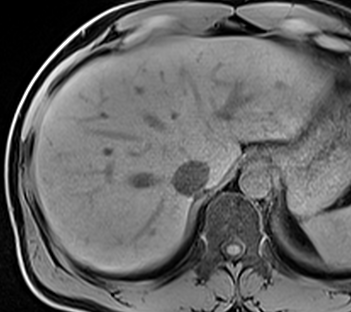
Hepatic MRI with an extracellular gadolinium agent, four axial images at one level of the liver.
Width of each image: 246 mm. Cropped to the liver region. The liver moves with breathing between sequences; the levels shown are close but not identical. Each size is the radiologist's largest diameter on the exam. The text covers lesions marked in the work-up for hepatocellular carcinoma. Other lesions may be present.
Image 1 of 4: Pre-contrast T1 with fat suppression.
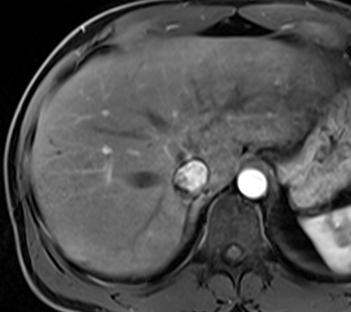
Image 2 of 4: Arterial phase T1 with fat suppression.
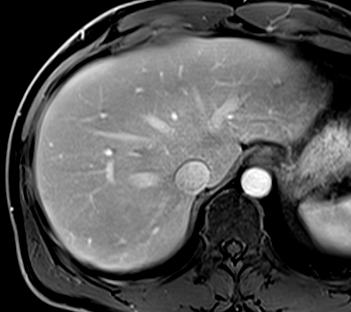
Image 3 of 4: Fat-suppressed T1, portal venous phase.
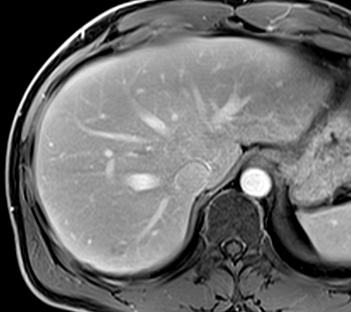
Image 4 of 4: T1 fat-sat after contrast, delayed phase.
{"impression": "This patient had no HCC. Chronic liver disease without cirrhosis."}